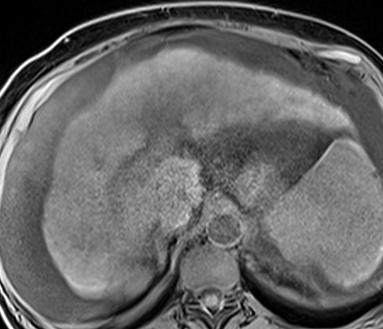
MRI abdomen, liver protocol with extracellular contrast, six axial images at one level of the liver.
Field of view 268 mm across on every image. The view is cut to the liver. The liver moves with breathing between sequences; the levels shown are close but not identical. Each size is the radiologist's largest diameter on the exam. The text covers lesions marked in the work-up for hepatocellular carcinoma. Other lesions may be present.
Image 1: Pre-contrast T1 with fat suppression. The 18 mm segment 3 lesion has no correlate on pre-contrast T1.
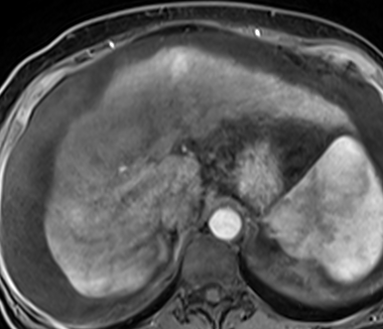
Image 2: T1 fat-sat after contrast, arterial phase. The lesion in segment 3 enhances more than the liver in the arterial phase.
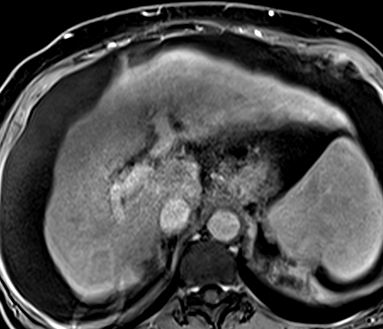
Image 3: Portal venous phase T1 with fat suppression. The lesion in segment 3 has nearly the same signal as the liver in the portal venous phase and has no enhancing capsule.
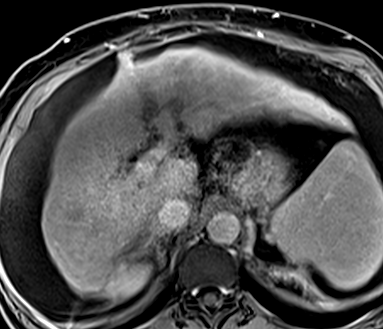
Image 4: Delayed phase T1 with fat suppression. The lesion in segment 3 is partly darker than the liver in the delayed phase (subtle washout).
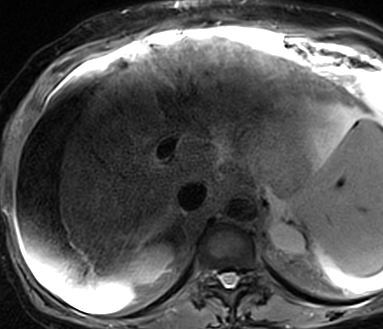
Image 5: T2 with fat suppression. The lesion in segment 3 is not visible on T2.
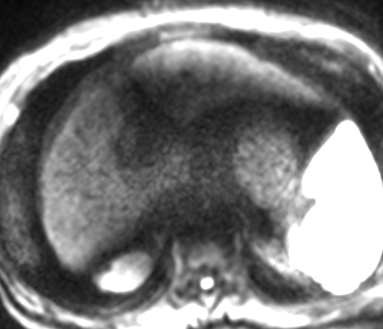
Image 6: Diffusion-weighted, high b-value (b = 800). The lesion in segment 3 is hyperintense on high b-value diffusion.
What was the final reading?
18 mm lesion in segment 3. Major LI-RADS features recorded: arterial phase hyperenhancement and washout. LR-5, definitely HCC. Diagnosed as hepatocellular carcinoma on imaging. A further lesion of 15 mm in segment 6 is also in view (LR-5, HCC by imaging).